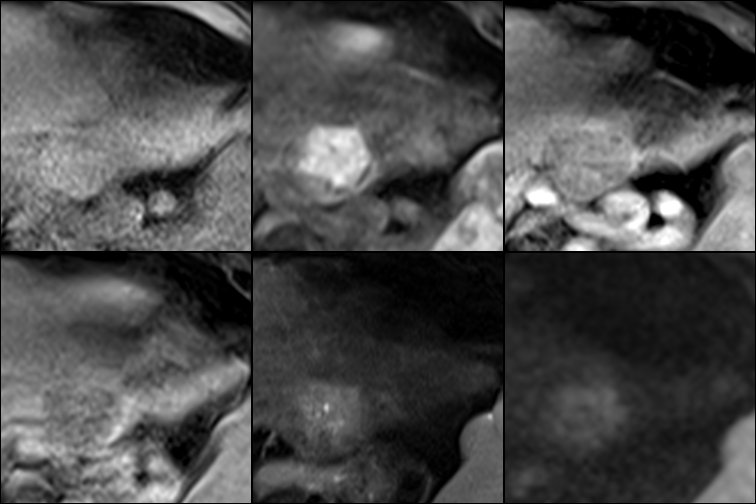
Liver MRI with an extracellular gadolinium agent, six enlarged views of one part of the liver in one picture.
Tiles from left to right. Upper row: pre-contrast T1; arterial phase; portal venous phase. Lower row: delayed phase; fat-suppressed T2; high-b DWI.
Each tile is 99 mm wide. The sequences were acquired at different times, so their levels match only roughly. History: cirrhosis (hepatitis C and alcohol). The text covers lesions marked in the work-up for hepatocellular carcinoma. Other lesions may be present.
- Findings: There is a lesion of 3.7 cm in segment 2. It is about isointense to the liver on pre-contrast T1. It is hyperenhancing in the arterial phase. It is brighter than the liver in the portal venous phase and has no enhancing capsule. It shows subtle washout in the delayed phase. It has high signal on T2. It is hyperintense on high b-value diffusion.
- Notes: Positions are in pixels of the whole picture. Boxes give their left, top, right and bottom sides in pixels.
- Position: Position of the lesion on the delayed phase tile: left=44, top=378, right=122, bottom=450. On the high-b DWI tile, the lesion lies within left=550, top=386, right=625, bottom=439.
- Impression: 3.7 cm segment 2 lesion. LR-5, definitely HCC. HCC by imaging criteria.